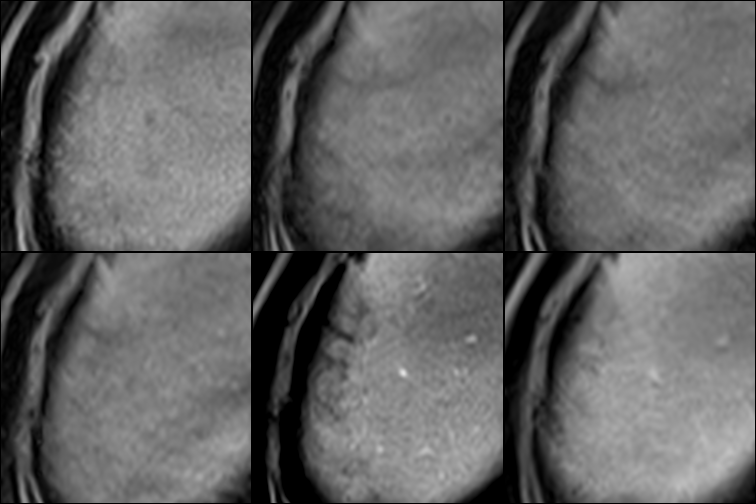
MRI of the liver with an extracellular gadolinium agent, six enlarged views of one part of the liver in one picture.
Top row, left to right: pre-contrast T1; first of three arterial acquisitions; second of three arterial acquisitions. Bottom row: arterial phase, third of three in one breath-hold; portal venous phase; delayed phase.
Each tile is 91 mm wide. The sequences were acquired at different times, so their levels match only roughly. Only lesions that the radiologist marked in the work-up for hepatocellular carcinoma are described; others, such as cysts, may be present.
No hepatocellular carcinoma was diagnosed in this patient. The liver is cirrhotic.